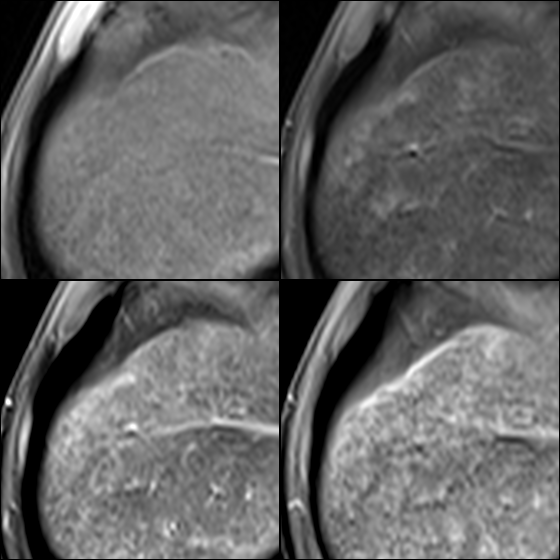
MRI abdomen, liver protocol with gadolinium, a panel of four enlarged axial views of the same region.
Top row, left to right: pre-contrast T1; arterial phase. Bottom row: portal venous phase; delayed phase.
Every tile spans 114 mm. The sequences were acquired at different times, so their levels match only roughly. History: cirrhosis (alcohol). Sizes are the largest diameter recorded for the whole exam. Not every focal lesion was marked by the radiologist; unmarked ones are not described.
This patient had no HCC.